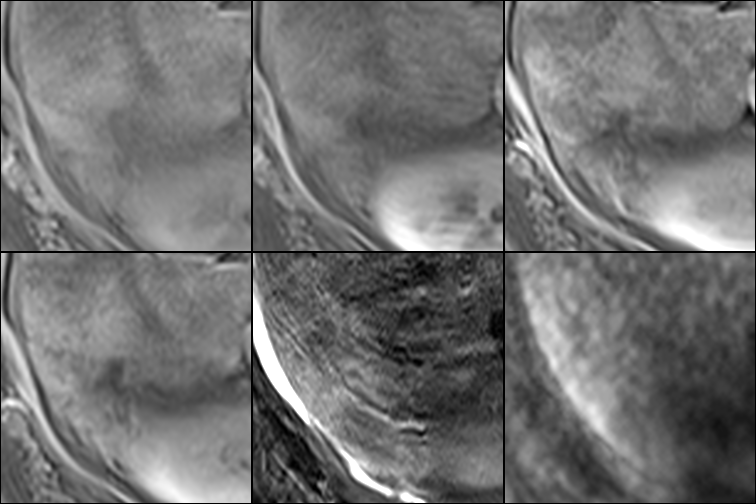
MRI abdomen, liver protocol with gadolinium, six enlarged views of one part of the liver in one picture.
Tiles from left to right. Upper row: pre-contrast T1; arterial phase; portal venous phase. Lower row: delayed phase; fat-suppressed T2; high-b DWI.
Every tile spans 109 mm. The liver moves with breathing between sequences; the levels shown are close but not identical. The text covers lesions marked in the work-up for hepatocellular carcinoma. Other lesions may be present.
- Impression: This patient had no HCC. The liver is cirrhotic.